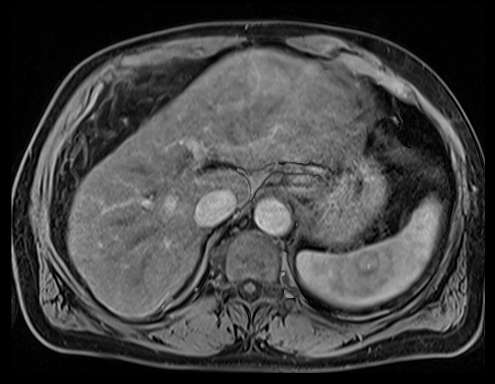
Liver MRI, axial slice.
Fat-suppressed T1, arterial phase.
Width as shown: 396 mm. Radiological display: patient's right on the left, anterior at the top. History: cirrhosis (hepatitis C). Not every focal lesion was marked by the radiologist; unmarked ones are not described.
21 mm segment 6 lesion. It enhances more than the liver in the arterial phase.
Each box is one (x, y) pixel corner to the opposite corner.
The lesion lies within (165, 190) to (186, 215).